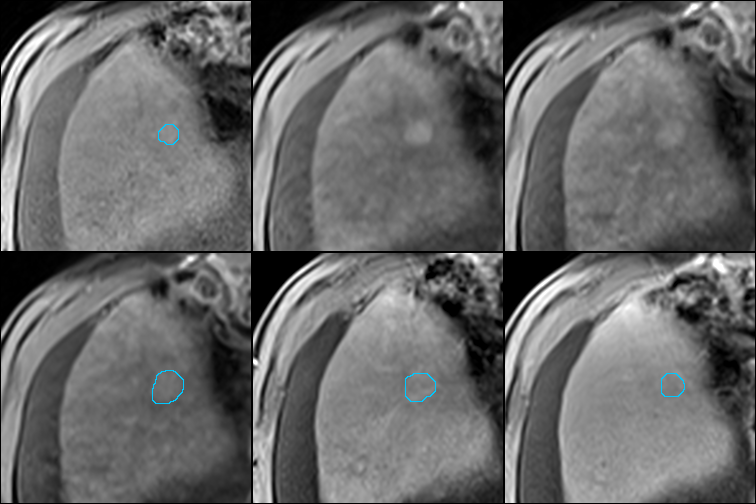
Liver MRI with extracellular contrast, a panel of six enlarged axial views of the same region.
Top row, left to right: pre-contrast T1; first of three arterial acquisitions; second of three arterial acquisitions. Bottom row: arterial phase, third of three in one breath-hold; portal venous phase; delayed phase.
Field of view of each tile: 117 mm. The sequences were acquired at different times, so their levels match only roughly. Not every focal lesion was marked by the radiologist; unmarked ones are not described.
Findings: This image shows a 1.8 cm lesion in segment V. It is slightly brighter than the liver on pre-contrast T1. It is brighter than the liver in the arterial phase. It is about isointense to the liver in the portal venous phase. It is darker than the liver in the delayed phase (washout). An enhancing capsule was recorded for this lesion. These views pass off its widest part.
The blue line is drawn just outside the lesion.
Conclusion: Lesion of 1.8 cm in segment V. LR-5 (definitely HCC). HCC by imaging criteria.